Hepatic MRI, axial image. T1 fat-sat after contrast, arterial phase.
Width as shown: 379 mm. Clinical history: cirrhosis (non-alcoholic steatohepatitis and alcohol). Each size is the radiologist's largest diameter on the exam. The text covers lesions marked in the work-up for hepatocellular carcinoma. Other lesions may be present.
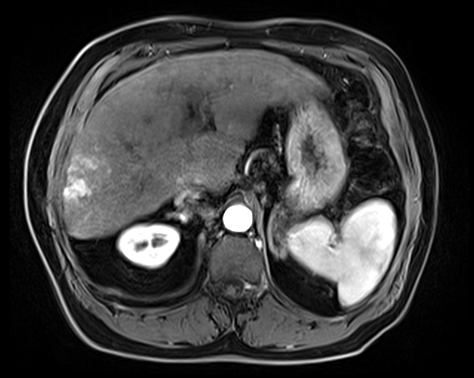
Reading: A 6.3 cm lesion in segments V, VI, VII and VIII is seen. It is hyperenhancing in the arterial phase.
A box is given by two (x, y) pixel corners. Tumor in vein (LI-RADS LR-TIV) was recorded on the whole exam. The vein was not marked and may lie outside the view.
The lesion lies within (63, 144)-(113, 201).
Conclusion: Biopsy showed hepatocellular carcinoma.